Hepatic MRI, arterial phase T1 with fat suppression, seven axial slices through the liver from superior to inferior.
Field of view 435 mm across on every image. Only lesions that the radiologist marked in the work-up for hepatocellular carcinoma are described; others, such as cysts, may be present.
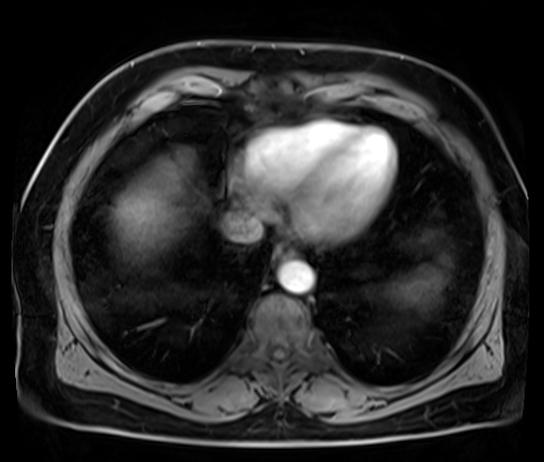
1.
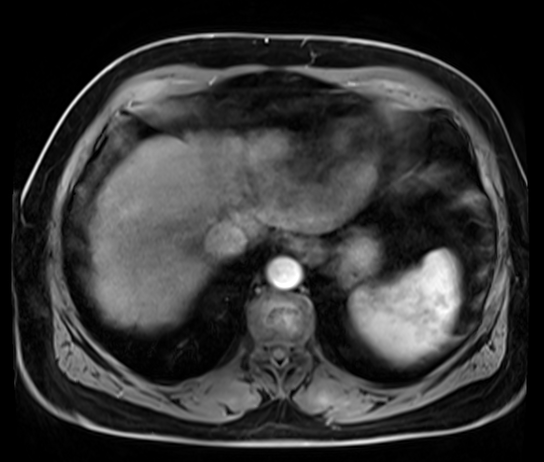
2.
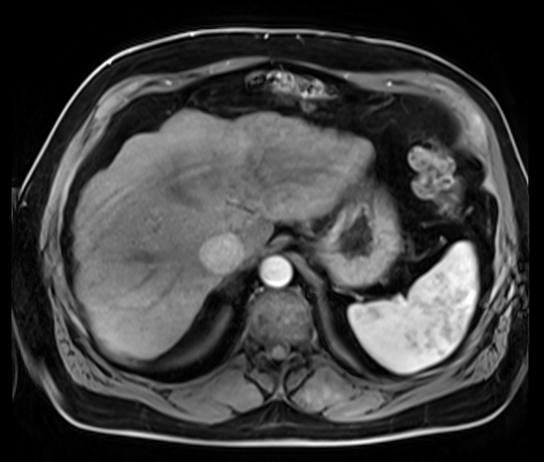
3.
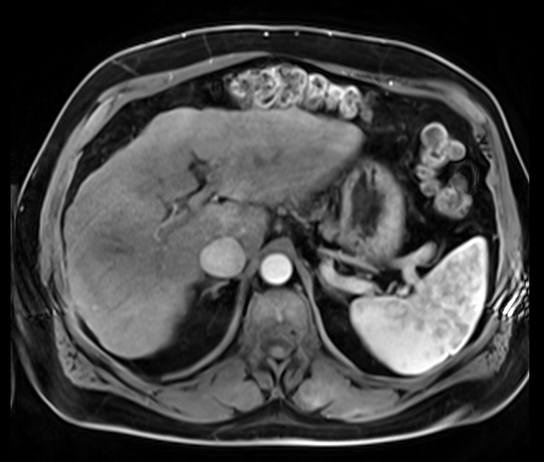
4.
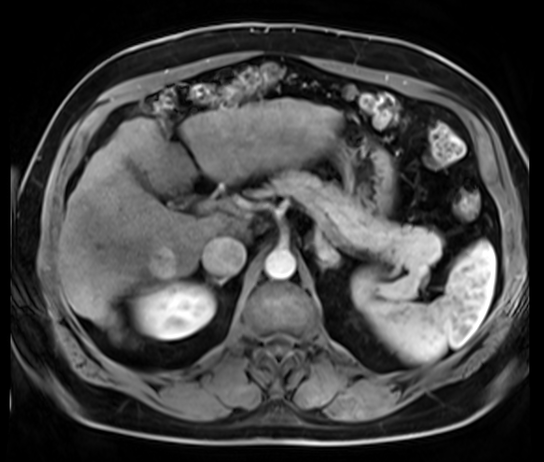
5. A 32 mm segment VI lesion shows arterial phase hyperenhancement.
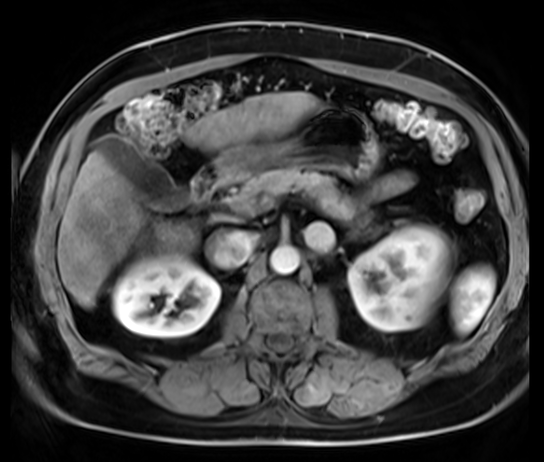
6.
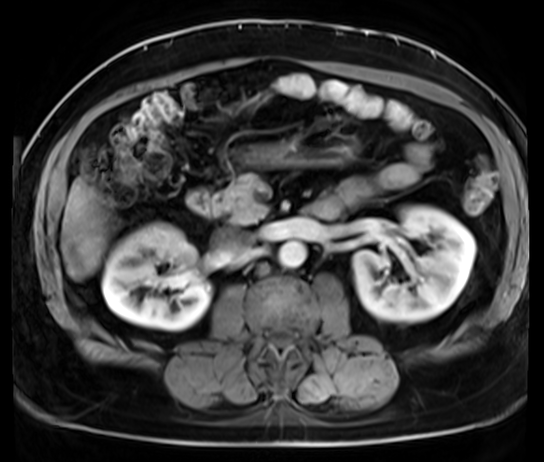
7.
Marked on the whole exam (one): 32 mm lesion in segment VI, LR-5, HCC by imaging. Recorded pattern: single tumor; Barcelona criteria: early stage. The liver is cirrhotic. The radiologist recorded moderate cirrhotic distortion.